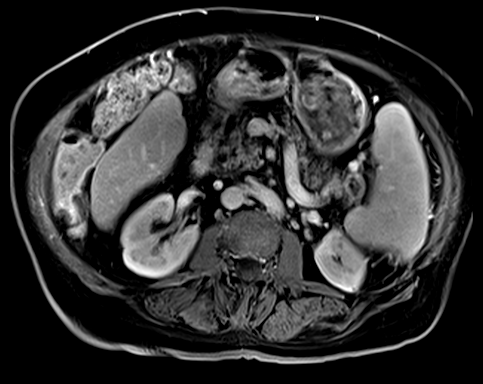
MRI of the liver, transverse image.
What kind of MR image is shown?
Portal venous phase T1 with fat suppression.
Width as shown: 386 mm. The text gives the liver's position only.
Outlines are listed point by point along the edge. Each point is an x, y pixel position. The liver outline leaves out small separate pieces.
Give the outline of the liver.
The outline of the liver runs through (165, 93) (172, 93) (177, 100) (178, 117) (181, 122) (180, 148) (172, 159) (168, 169) (163, 174) (154, 178) (144, 186) (136, 189) (125, 199) (116, 212) (116, 222) (113, 227) (111, 229) (107, 229) (99, 224) (95, 214) (95, 179) (99, 166) (126, 139) (150, 106).